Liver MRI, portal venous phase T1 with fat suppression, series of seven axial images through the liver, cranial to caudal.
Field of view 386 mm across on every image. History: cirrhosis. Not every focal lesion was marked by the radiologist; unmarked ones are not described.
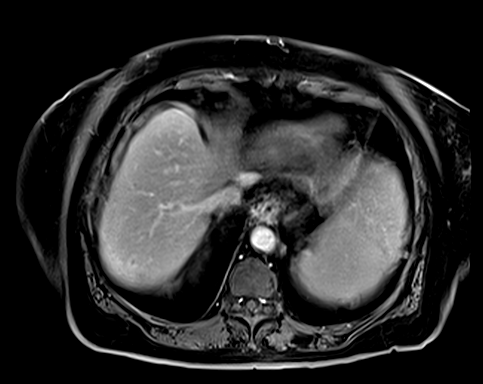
1. A lesion of 12 mm in segment 7 does not wash out in the portal venous phase and has an enhancing capsule.
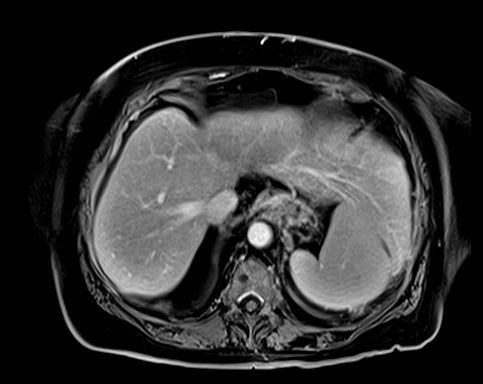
2.
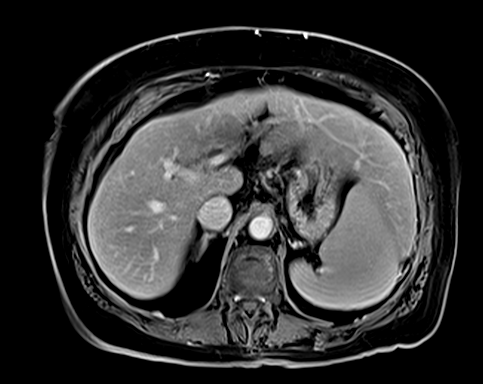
3. A 44 mm segment 4 lesion washes out in the portal venous phase.
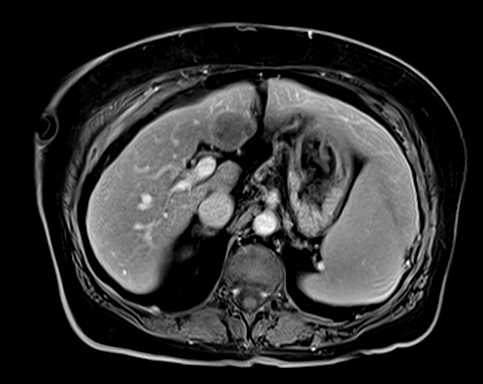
4. The lesion in segment 4 is seen again.
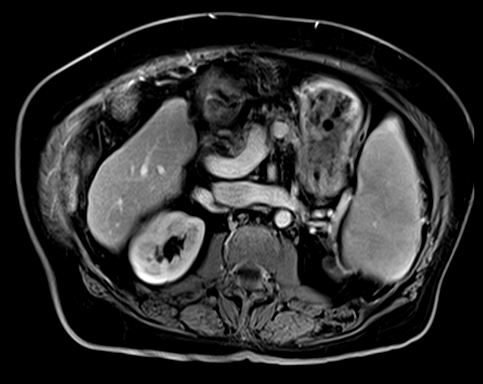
5.
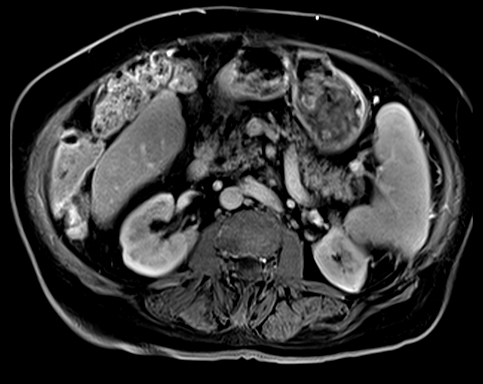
6.
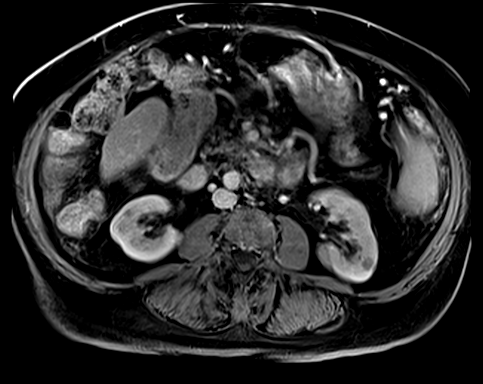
7.
- Impression: Two lesions marked on this exam: 44 mm segment 4 lesion, LR-5, HCC by imaging; 12 mm lesion in segment 7, LR-4, presumed dysplastic nodule. Single tumor, early stage by the Barcelona criteria. Background liver as recorded for the exam: moderate cirrhotic distortion and varices as a sign of portal hypertension.